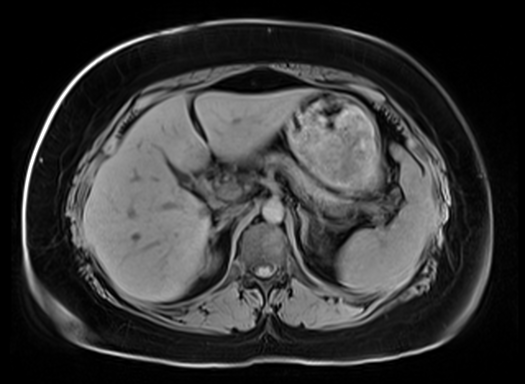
Liver MRI, transverse image.
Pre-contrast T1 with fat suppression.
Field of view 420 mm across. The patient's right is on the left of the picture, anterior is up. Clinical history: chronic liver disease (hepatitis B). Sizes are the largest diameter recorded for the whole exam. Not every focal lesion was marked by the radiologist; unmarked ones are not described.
- Findings: There is a nodule of 14 mm in segment V. It is darker than the liver on pre-contrast T1.
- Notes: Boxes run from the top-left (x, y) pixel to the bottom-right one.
- Position: Bounding box of the nodule: (199, 207) to (209, 219).
- Impression: Reading of the full exam: LR-2 (probably benign). Final label: hemangioma.